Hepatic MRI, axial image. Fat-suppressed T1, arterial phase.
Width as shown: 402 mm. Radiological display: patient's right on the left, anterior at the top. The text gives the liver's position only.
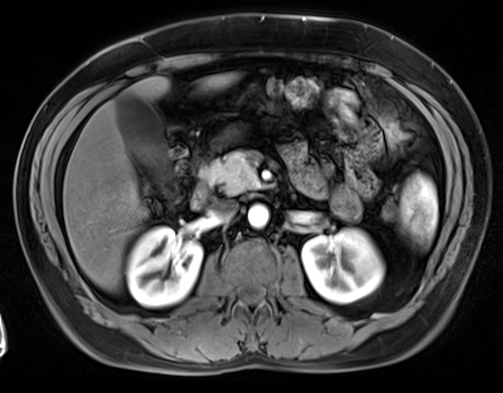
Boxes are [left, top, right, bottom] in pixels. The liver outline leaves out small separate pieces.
The liver lies within [64, 102, 140, 290]. A separate part of the liver in this plane: [133, 78, 167, 97]. Another part of it: [202, 76, 235, 90].